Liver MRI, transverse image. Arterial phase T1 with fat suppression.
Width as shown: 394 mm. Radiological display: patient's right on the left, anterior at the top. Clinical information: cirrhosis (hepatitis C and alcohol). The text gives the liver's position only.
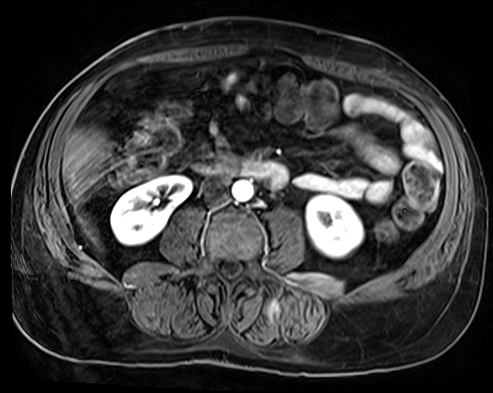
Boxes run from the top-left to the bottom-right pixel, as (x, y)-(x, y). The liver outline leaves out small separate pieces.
Bounding box of the liver: (66, 133)-(103, 197).